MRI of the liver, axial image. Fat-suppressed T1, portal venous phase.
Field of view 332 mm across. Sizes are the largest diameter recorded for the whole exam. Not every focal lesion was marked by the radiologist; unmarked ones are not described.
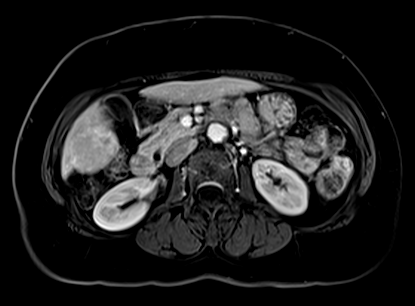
A mass of 4.7 cm in segment 5 is seen. It has nearly the same signal as the liver in the portal venous phase. An enhancing capsule in the portal venous phase was recorded for this lesion. Washout in the portal venous phase was recorded for this lesion and is subtle at most on this image. On the whole exam it was read as LI-RADS category LR-5 (definitely HCC). Biopsy showed well differentiated hepatocellular carcinoma.